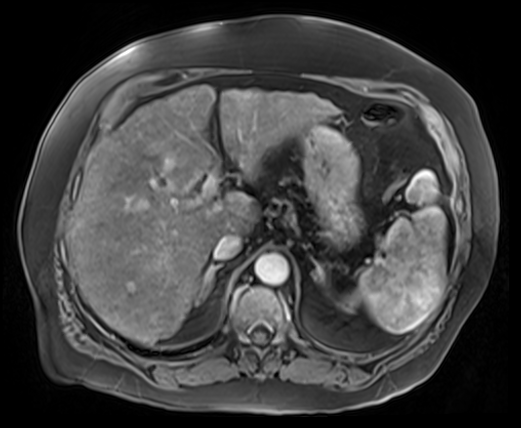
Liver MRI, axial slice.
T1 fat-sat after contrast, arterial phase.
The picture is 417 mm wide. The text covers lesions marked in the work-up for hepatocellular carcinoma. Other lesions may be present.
{"findings": "There is an 11 mm lesion in segment VII. It enhances more than the liver in the arterial phase. Lesion of 14 mm in segment V. It shows arterial phase hyperenhancement. Lesion of 15 mm in segment IV. It enhances more than the liver in the arterial phase. It is cut away from its widest part here."}